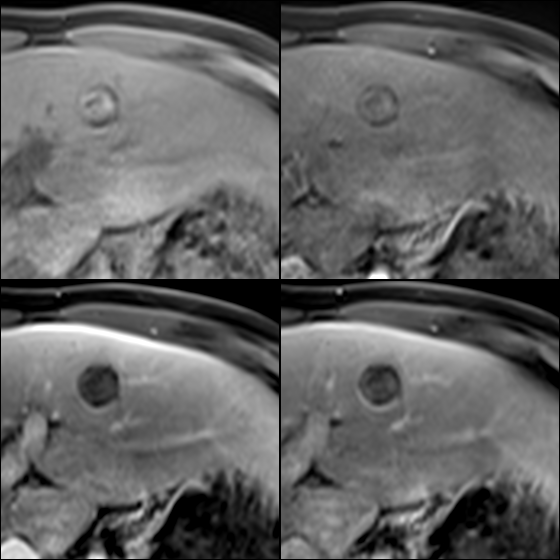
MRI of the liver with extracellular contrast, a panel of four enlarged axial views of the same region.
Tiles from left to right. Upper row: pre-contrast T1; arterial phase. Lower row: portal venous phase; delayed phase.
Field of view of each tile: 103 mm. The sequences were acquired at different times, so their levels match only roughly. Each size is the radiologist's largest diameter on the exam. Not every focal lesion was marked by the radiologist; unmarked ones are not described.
Description: A lesion of 18 mm in segment II is seen. It has nearly the same signal as the liver on pre-contrast T1. It has nearly the same signal as the liver in the arterial phase. It washes out in the portal venous phase. It washes out in the delayed phase. An enhancing capsule was recorded for this lesion. Arterial phase hyperenhancement was recorded for this lesion but is not obvious on these views.
Conclusion: Lesion of 18 mm in segment II. Further features on the exam: blood products in the lesion and necrosis. LR-5, definitely HCC. HCC by imaging criteria.